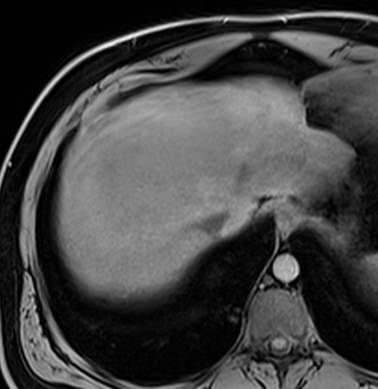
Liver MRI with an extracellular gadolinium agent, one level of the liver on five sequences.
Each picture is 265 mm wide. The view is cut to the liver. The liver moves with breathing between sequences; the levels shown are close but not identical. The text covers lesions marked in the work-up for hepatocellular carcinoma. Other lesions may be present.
1. Unenhanced T1 fat-sat.
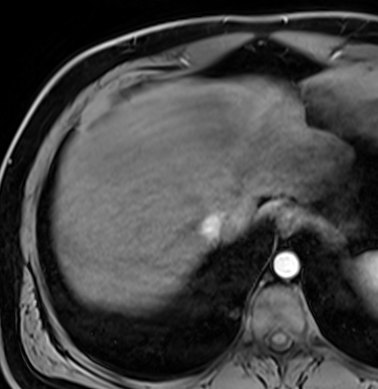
2. First of three arterial acquisitions.
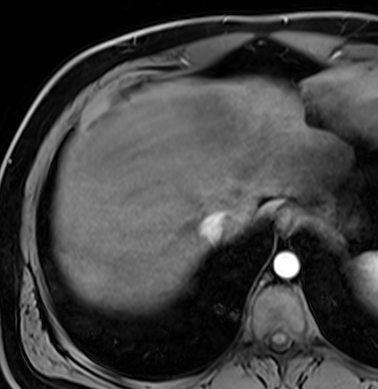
3. Second of three arterial acquisitions.
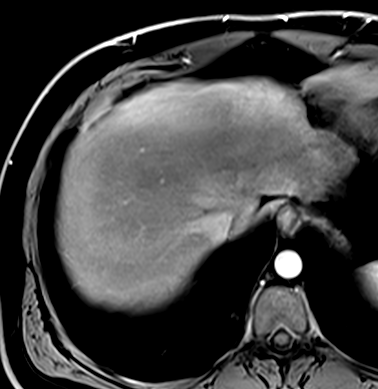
4. T1 fat-sat after contrast, portal venous phase.
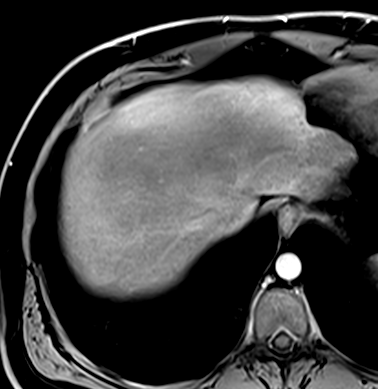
5. T1 fat-sat after contrast, delayed phase.
{"impression": "No hepatocellular carcinoma was diagnosed in this patient. Background: cirrhosis."}